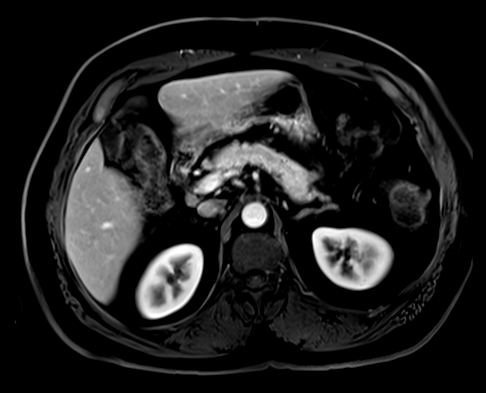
Hepatic MRI, transverse image.
Portal venous phase T1 with fat suppression.
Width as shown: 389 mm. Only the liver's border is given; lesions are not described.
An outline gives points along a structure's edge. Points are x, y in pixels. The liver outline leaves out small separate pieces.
The liver's border passes through 93,141 95,141 97,147 101,166 104,169 111,169 114,172 117,172 123,178 138,218 137,239 132,250 119,266 111,288 111,296 106,302 95,296 81,279 66,245 66,220 68,218 69,189 78,165 83,160 86,151 93,144. Another part of it: 254,71 277,71 282,73 282,76 261,88 242,103 215,115 179,121 173,119 169,113 160,106 157,100 158,90 166,83 172,83 175,81 205,80 208,78 246,74.